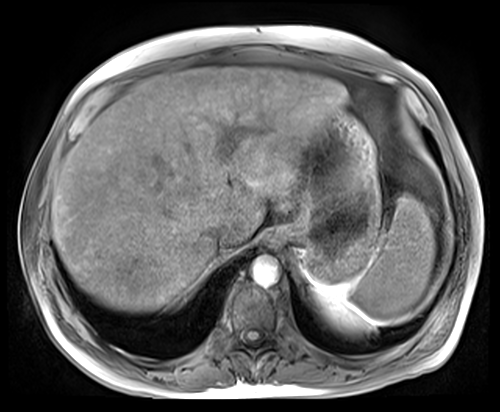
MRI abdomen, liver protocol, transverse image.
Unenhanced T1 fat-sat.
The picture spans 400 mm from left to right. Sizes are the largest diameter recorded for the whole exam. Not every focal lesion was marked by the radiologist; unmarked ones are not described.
{"findings": "1.7 cm lesion in segment VIII. It is slightly brighter than the liver on pre-contrast T1.", "impression": "Reading of the full exam: LI-RADS LR-3. The radiologist's working diagnosis was a dysplastic nodule."}